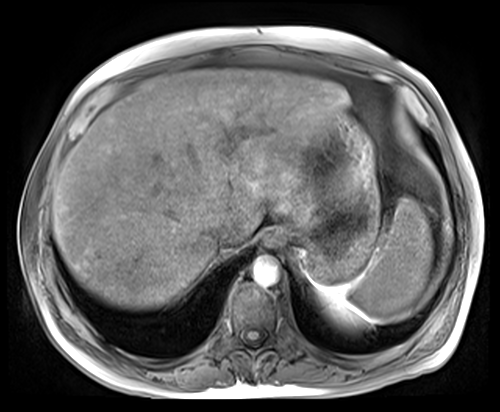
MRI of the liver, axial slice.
Fat-suppressed T1 before contrast.
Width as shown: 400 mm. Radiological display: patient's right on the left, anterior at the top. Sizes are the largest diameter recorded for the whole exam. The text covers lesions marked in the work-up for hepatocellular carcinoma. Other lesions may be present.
Reading: There is a 1.7 cm lesion in segment 8. It is slightly brighter than the liver on pre-contrast T1. It is cut away from its widest part here.
Summary: On the whole exam it was read as LR-3, intermediate probability of malignancy. The radiologist's working diagnosis was a dysplastic nodule.